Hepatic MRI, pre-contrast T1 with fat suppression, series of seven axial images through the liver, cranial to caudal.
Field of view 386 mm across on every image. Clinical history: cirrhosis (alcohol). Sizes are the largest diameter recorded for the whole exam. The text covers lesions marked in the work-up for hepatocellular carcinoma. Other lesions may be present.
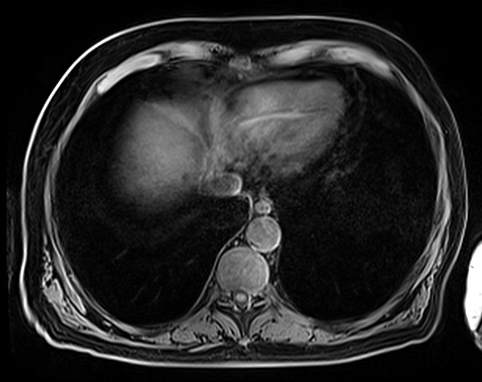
(1/7)
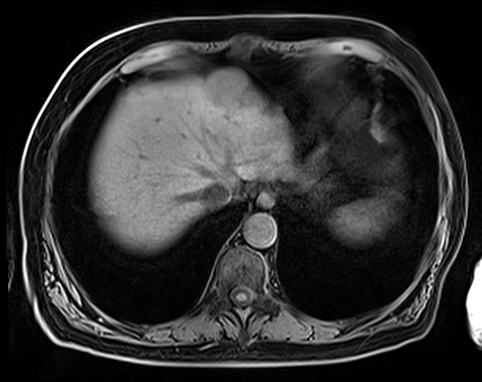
(2/7)
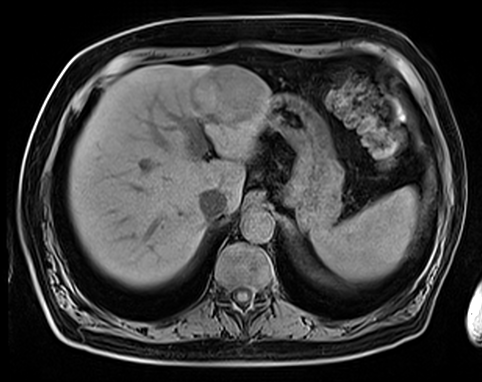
(3/7) A 62 mm lesion in segments II and III has low signal on pre-contrast T1.
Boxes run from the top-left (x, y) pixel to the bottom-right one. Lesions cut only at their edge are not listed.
The lesion lies within (193, 64) to (268, 121).
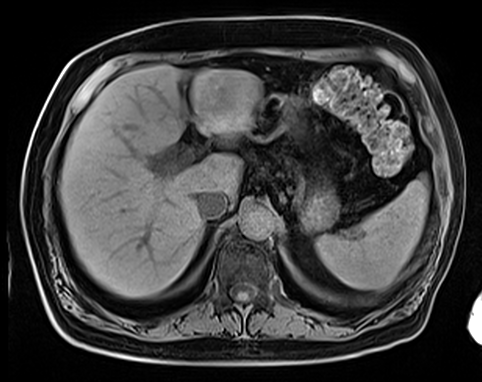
(4/7) The lesion is seen again. The lesion lies within (194, 69) to (268, 115).
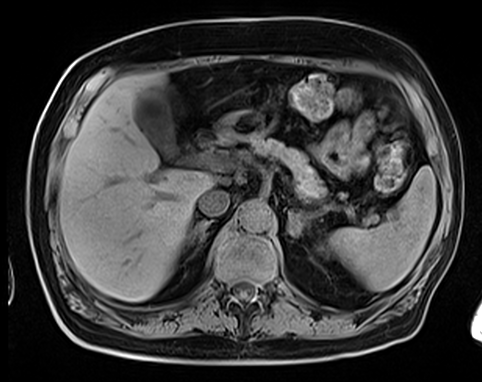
(5/7)
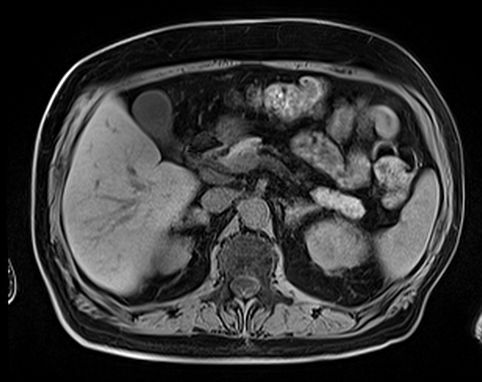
(6/7)
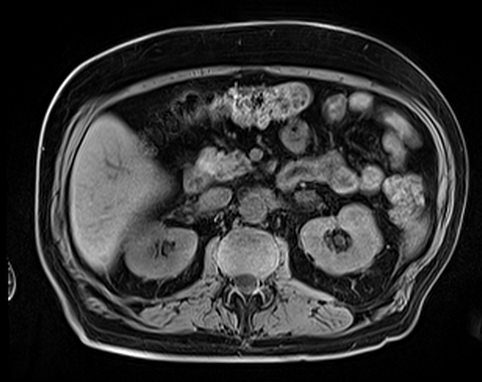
(7/7)
Marked on the whole exam (one): 62 mm lesion in segments II and III, LR-5, HCC by imaging. Single tumor, early stage by the Barcelona criteria. Background liver as recorded for the exam: mild cirrhotic distortion and varices as a sign of portal hypertension.